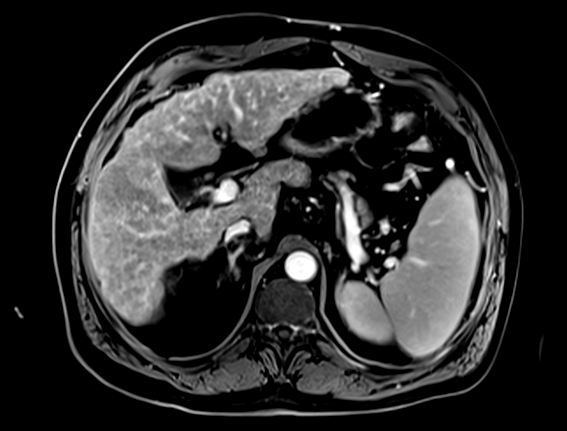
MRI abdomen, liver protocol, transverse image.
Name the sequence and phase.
Delayed phase T1 with fat suppression.
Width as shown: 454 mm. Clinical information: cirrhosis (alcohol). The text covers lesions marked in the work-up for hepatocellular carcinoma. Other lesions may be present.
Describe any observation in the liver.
4.8 cm lesion in segment V. It has nearly the same signal as the liver in the delayed phase and is bordered by an enhancing capsule. This slice passes off its center. The radiologist also recorded washout in the delayed phase, which is at most subtle on this image.
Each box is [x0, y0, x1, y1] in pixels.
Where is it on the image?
Bounding box of the lesion: [126, 159, 160, 188].
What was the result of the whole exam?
Reading of the full exam: LR-5, definitely HCC. Biopsy: well differentiated hepatocellular carcinoma.